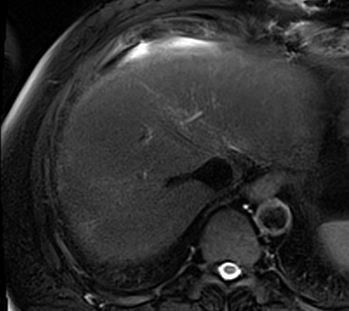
MRI abdomen, liver protocol with an extracellular gadolinium agent, one level of the liver on eight sequences.
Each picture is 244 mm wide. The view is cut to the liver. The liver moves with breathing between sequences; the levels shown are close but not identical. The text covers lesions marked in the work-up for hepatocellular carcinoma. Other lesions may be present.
Image 1 of 8: T2 fat-sat. The 9 mm segment 4 lesion cannot be told from the liver on T2.
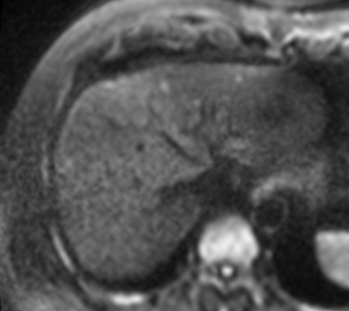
Image 2 of 8: DWI at high b-value (b = 800 s/mm²). The lesion has high signal on high b-value diffusion.
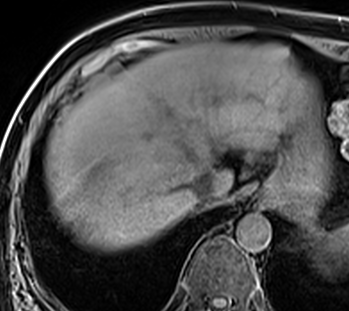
Image 3 of 8: Unenhanced T1 fat-sat. The lesion has no correlate on pre-contrast T1.
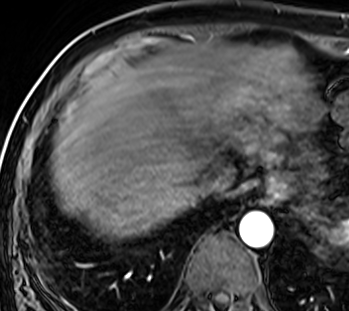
Image 4 of 8: First of three arterial acquisitions.
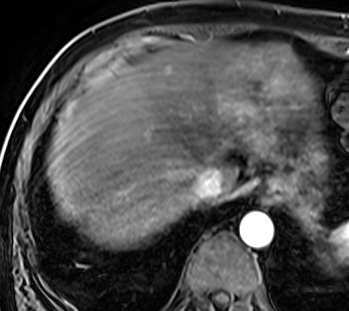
Image 5 of 8: Arterial phase, second of three in one breath-hold.
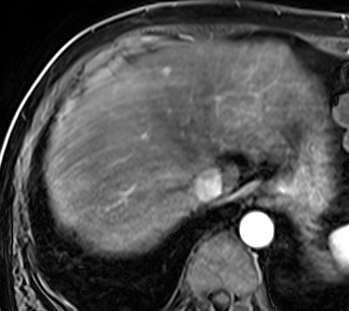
Image 6 of 8: Third of three arterial acquisitions. The lesion shows arterial phase hyperenhancement.
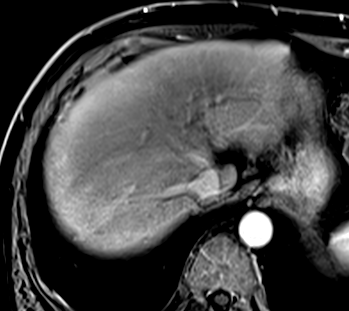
Image 7 of 8: T1 fat-sat after contrast, portal venous phase. The lesion is about isointense to the liver in the portal venous phase and shows no capsule.
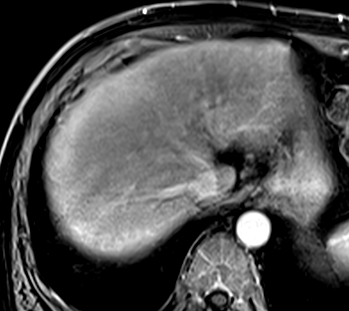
Image 8 of 8: Fat-suppressed T1, delayed phase. The lesion cannot be told from the liver in the delayed phase.
Findings: The radiologist also recorded washout in the portal venous phase, which is at most subtle on these images.
IMPRESSION: Lesion of 9 mm in segment 4. Major LI-RADS features recorded: arterial phase hyperenhancement and washout. LR-4 (probably HCC). The radiologist's working diagnosis was a dysplastic nodule.